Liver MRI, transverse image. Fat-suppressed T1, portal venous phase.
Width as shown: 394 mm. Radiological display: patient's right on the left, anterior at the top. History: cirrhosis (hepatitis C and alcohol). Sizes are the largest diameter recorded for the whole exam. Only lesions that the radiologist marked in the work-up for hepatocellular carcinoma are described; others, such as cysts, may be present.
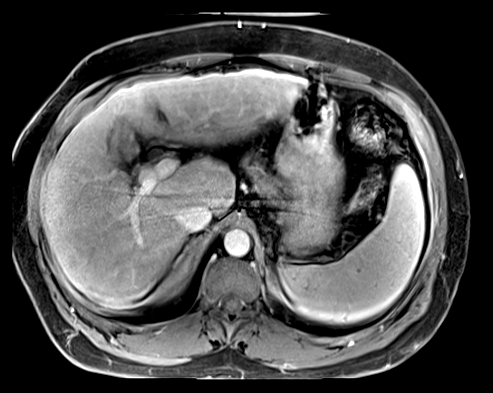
This image shows an observation in segment 8. It shows subtle washout in the portal venous phase. This slice passes off its center. An enhancing capsule in the portal venous phase was recorded for this lesion.
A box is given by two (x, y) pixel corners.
Position of the observation: (89, 170)-(104, 190). On the whole exam it was read as LR-5 (definitely HCC). HCC by imaging criteria.